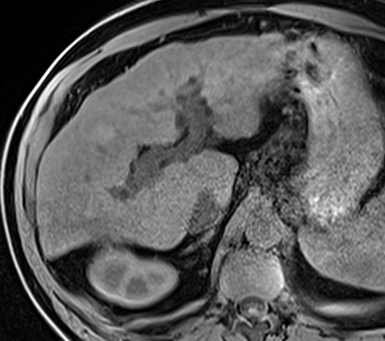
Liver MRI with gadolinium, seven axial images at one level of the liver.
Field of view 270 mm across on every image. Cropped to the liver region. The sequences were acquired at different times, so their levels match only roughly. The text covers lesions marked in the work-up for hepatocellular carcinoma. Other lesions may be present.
Image 1 of 7: Unenhanced T1 fat-sat. A lesion of 2.8 cm in segment 8 is slightly brighter than the liver on pre-contrast T1.
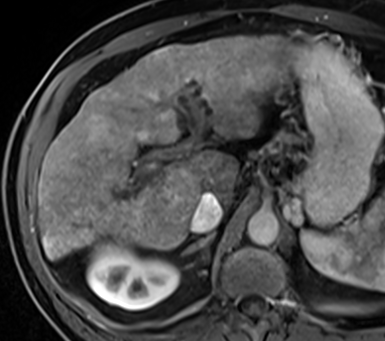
Image 2 of 7: Arterial phase T1 with fat suppression. The lesion is brighter than the liver in the arterial phase.
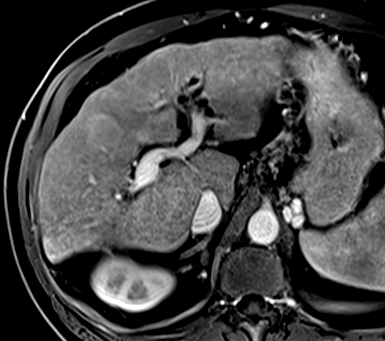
Image 3 of 7: Fat-suppressed T1, portal venous phase. The lesion shows no washout in the portal venous phase.
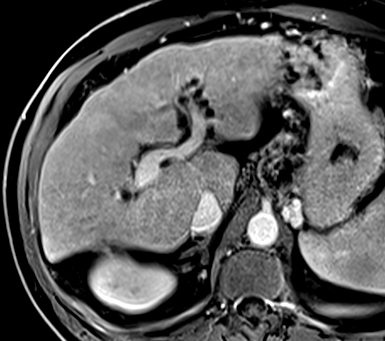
Image 4 of 7: T1 fat-sat after contrast, delayed phase. The lesion does not wash out in the delayed phase.
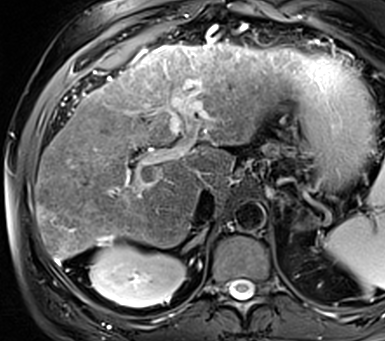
Image 5 of 7: T2 with fat suppression. The lesion is about isointense to the liver on T2.
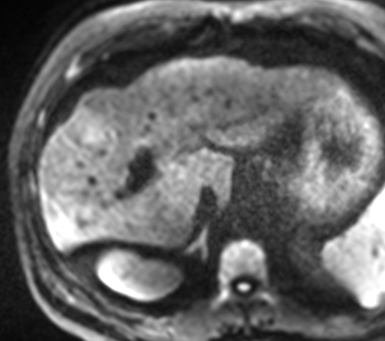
Image 6 of 7: Diffusion-weighted, high b-value (b = 800 s/mm²). The lesion is brighter than the liver on high b-value diffusion.
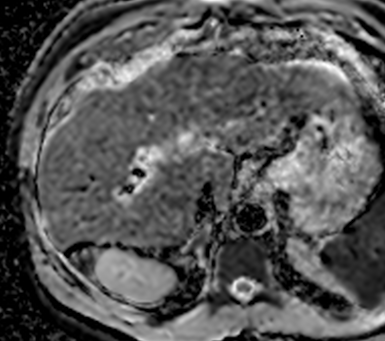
Image 7 of 7: ADC map. The lesion cannot be told from the liver on the ADC map.
{"findings": "An enhancing capsule was recorded for this lesion.", "impression": "2.8 cm segment 8 lesion. LR-5 (definitely HCC). Diagnosed as hepatocellular carcinoma on imaging."}